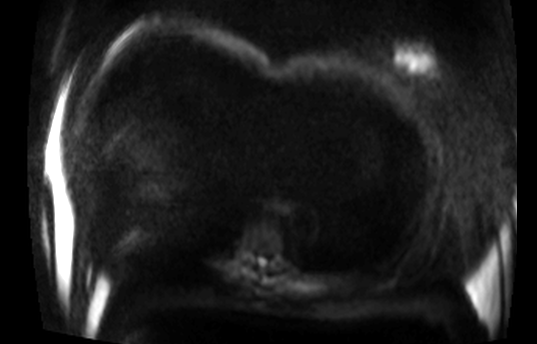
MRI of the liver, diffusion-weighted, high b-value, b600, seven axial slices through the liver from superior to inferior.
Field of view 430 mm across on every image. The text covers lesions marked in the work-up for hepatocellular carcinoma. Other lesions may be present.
1.
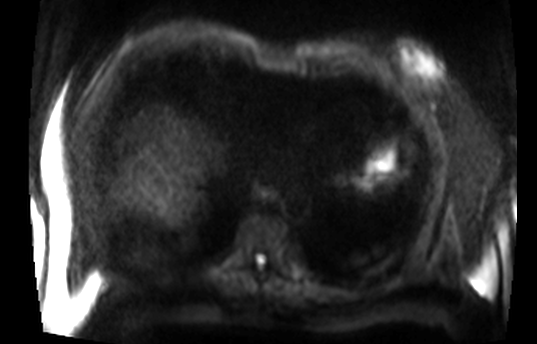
2.
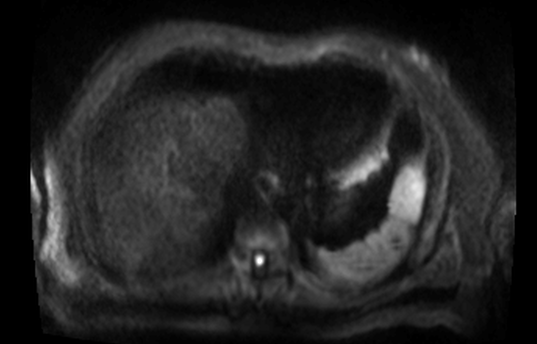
3.
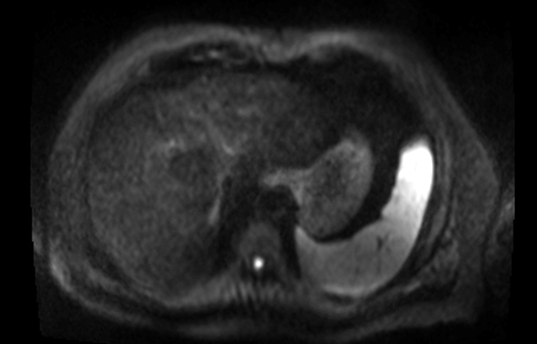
4.
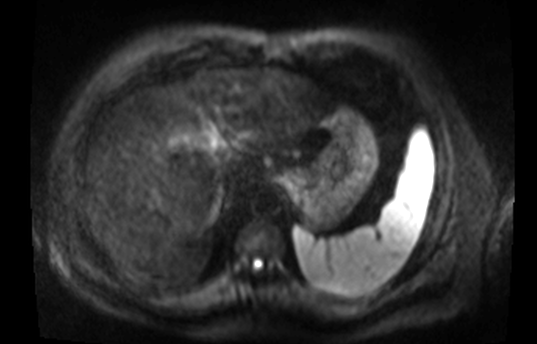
5.
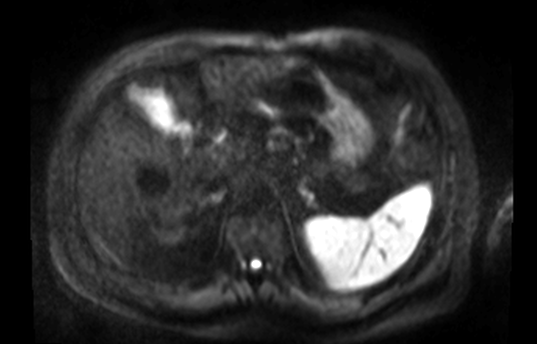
6. A lesion of 34 mm in segment V is visible on high b-value diffusion.
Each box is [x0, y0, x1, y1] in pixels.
Position of the lesion: [132, 156, 168, 198].
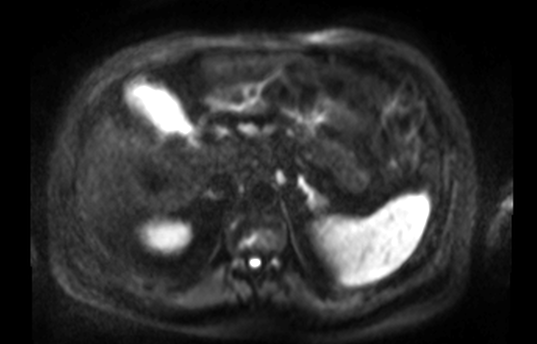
7. The lesion is seen again. The lesion lies within [135, 160, 168, 195].
One lesion marked on this exam: 34 mm segment V lesion, LR-5, biopsy-proven HCC. Single tumor, early stage by the Barcelona criteria. Background: cirrhosis. Background liver as recorded for the exam: moderate cirrhotic distortion.